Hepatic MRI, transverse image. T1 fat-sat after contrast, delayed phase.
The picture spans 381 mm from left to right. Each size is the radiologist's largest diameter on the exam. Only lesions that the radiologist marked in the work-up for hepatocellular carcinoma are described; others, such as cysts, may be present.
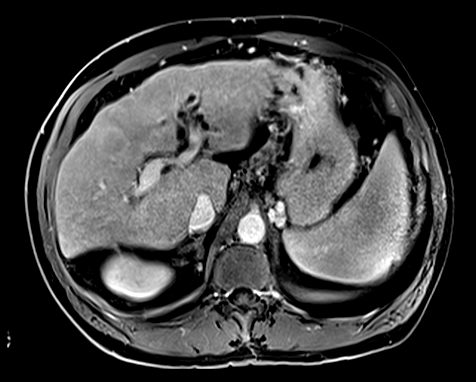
FINDINGS: There is a 2.8 cm segment VIII lesion. It has nearly the same signal as the liver in the delayed phase. An enhancing capsule in the delayed phase was recorded for this lesion.